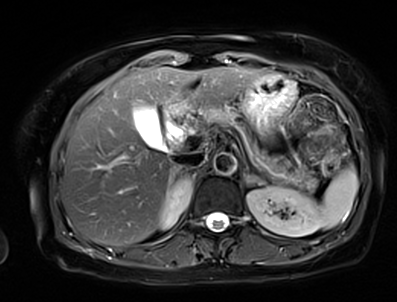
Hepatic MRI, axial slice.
T2 fat-sat.
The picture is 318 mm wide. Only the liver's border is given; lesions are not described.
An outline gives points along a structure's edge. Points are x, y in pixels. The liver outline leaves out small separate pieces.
The liver's border passes through (160, 69) (170, 69) (175, 72) (190, 72) (193, 74) (196, 72) (211, 72) (219, 69) (234, 69) (247, 74) (254, 74) (257, 72) (277, 72) (270, 72) (257, 77) (242, 86) (235, 95) (219, 106) (207, 106) (203, 108) (201, 106) (187, 103) (183, 100) (172, 103) (147, 101) (133, 105) (131, 107) (131, 129) (137, 142) (145, 150) (162, 154) (167, 160) (168, 166) (164, 177) (163, 191) (158, 202) (155, 222) (142, 235) (133, 239) (112, 240) (110, 242) (100, 240) (89, 235) (77, 225) (65, 202) (63, 189) (65, 186) (66, 166) (68, 164) (71, 147) (83, 121) (102, 99) (104, 99) (126, 78) (148, 70).